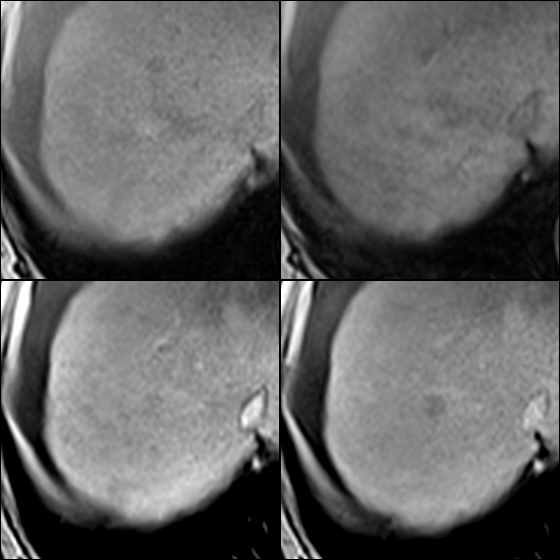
MRI abdomen, liver protocol with gadolinium, a panel of four enlarged axial views of the same region.
Tiles from left to right. Upper row: pre-contrast T1; arterial phase. Lower row: portal venous phase; delayed phase.
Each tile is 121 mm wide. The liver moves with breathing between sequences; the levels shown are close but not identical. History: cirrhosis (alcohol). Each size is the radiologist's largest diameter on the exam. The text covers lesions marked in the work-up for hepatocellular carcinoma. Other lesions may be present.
An observation of 15 mm in segment VII is seen. It is mildly hyperintense on pre-contrast T1. It is brighter than the liver in the arterial phase. It has nearly the same signal as the liver in the portal venous phase. It is darker than the liver in the delayed phase (washout). The radiologist also recorded an enhancing capsule in the delayed phase.
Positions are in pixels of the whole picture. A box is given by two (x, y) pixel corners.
Position of the observation on the pre-contrast T1 tile: (138, 110)-(171, 141). Major features: arterial phase hyperenhancement, washout and an enhancing capsule. LR-5, definitely HCC. Biopsy: moderately differentiated hepatocellular carcinoma.